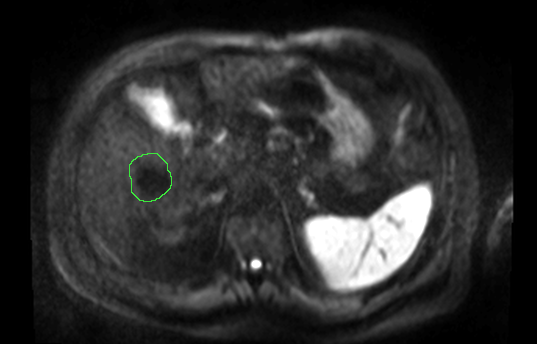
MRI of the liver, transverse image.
DWI at high b-value (b = 600 s/mm²).
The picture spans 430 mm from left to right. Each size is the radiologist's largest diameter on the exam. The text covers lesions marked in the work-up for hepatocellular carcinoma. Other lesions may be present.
There is a lesion of 3.4 cm in segment 5. It can be seen on high b-value diffusion.
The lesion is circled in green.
Reading of the full exam: LI-RADS category LR-5 (definitely HCC). Tissue diagnosis: well differentiated HCC.